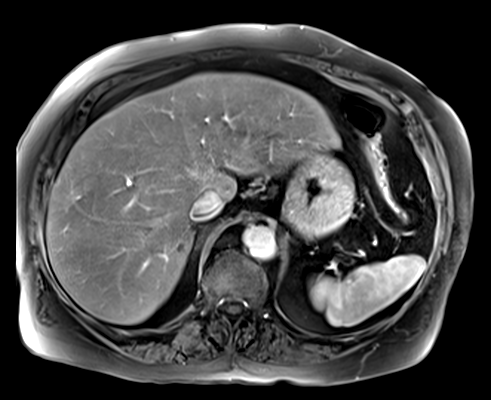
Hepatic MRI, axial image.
T1 fat-sat after contrast, portal venous phase.
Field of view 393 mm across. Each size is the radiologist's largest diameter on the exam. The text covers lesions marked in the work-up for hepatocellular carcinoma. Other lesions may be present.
A 13 mm lesion in segment 8 is seen. It is partly darker than the liver in the portal venous phase (subtle washout) and is bordered by an enhancing capsule. This slice passes off its center. A 12 mm segment 6 lesion is seen. It is darker than the liver in the portal venous phase (washout) and has an enhancing capsule.
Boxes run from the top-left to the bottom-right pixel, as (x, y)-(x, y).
Bounding box of the lesion in segment 8: (147, 185)-(155, 193). The lesion in segment 6 lies within (175, 242)-(184, 252). Whole exam. The lesion in segment 8: LR-5, HCC by imaging. The lesion in segment 6: LR-5, HCC by imaging.